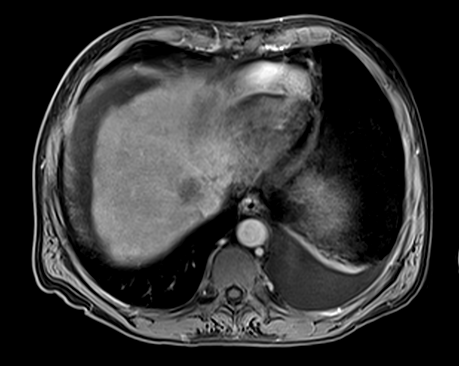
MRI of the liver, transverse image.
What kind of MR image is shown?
Portal venous phase T1 with fat suppression.
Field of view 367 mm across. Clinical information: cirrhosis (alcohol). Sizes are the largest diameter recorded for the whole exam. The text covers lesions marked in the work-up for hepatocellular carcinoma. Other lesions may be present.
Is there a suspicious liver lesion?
A lesion of 28 mm in segment VIII is seen. It is darker than the liver in the portal venous phase. The radiologist also recorded an enhancing capsule in the portal venous phase.
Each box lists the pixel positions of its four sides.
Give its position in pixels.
Bounding box of the lesion: left=178, top=178, right=203, bottom=205. A second reader placed it within left=176, top=176, right=205, bottom=204.
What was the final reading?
Reading of the full exam: LR-5 (definitely HCC). Biopsy showed hepatocellular carcinoma.